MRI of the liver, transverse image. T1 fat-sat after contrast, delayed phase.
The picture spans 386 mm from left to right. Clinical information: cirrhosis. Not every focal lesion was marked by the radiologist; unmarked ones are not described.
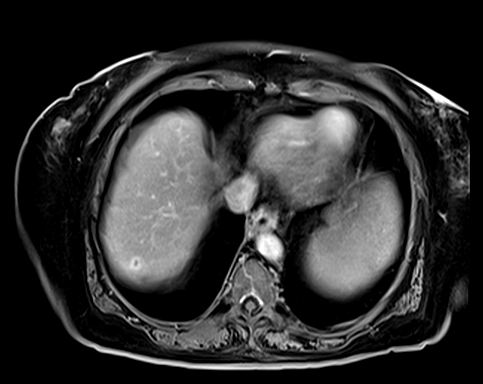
There is an observation of 12 mm in segment VII. It remains hyperintense to the liver in the delayed phase without washout and has an enhancing capsule.
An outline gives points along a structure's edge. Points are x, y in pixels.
Outline of the observation: 133,257 135,257 140,264 140,266 134,270 130,267.